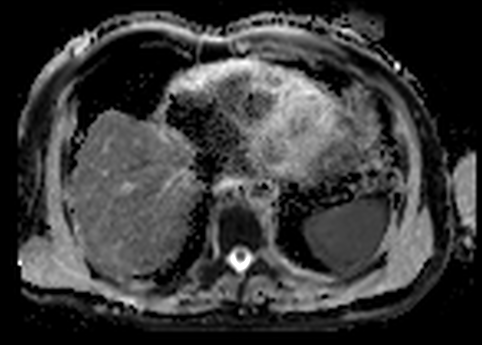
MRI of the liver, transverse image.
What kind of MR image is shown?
Apparent diffusion coefficient map.
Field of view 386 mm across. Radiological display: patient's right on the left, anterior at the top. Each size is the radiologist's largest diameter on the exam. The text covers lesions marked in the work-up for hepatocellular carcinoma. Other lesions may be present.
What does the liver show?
This patient had no HCC. Known cirrhosis.